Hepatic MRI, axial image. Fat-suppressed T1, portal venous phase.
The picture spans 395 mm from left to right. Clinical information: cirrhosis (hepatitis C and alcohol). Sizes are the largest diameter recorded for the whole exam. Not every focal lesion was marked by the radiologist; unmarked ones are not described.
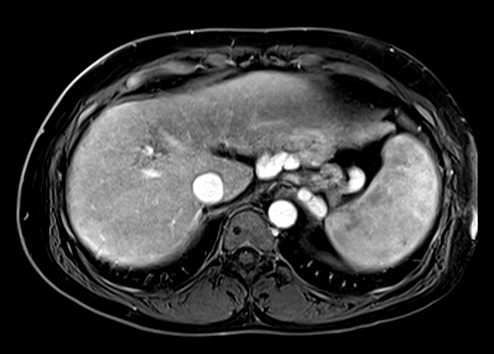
Description: 37 mm segment 2 mass. It is brighter than the liver in the portal venous phase and shows no capsule. The radiologist also recorded washout in the portal venous phase, which is hard to see on this image.
IMPRESSION: Reading of the full exam: LI-RADS category LR-5 (definitely HCC). HCC by imaging criteria.